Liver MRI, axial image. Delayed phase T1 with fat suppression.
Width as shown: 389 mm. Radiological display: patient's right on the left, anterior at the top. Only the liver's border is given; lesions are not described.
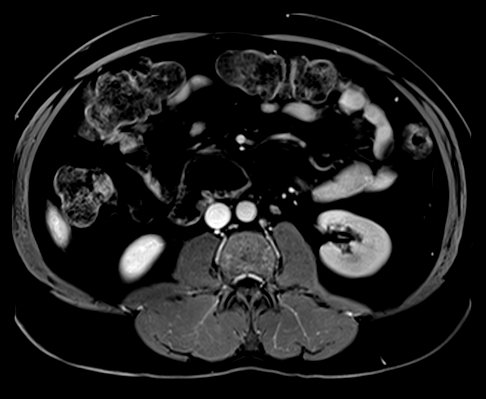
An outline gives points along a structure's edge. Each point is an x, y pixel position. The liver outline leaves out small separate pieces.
The outline of the liver runs through (49, 203) (64, 220) (70, 230) (70, 239) (64, 245) (60, 245) (50, 236) (44, 224) (44, 217).